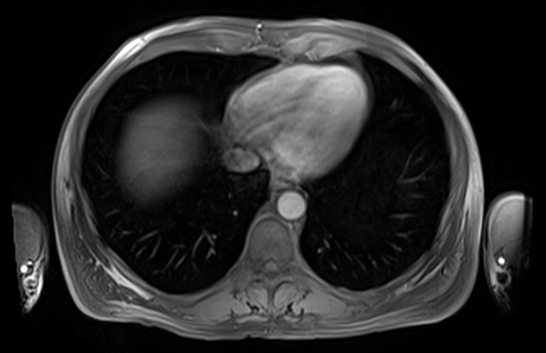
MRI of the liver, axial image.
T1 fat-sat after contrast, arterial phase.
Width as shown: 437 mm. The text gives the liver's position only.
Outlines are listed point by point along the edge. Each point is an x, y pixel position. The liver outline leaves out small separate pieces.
The liver's border passes through 162,101 172,101 175,104 180,104 188,109 199,110 199,147 192,162 192,169 187,177 184,187 182,187 174,197 163,204 145,206 143,204 138,204 133,199 123,181 124,142 126,140 129,125 133,118 146,106.